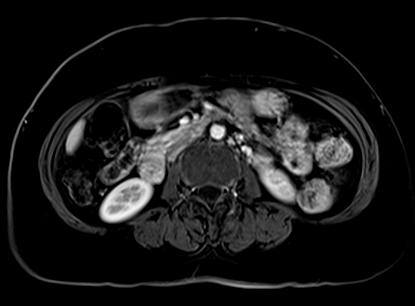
MRI of the liver, axial image.
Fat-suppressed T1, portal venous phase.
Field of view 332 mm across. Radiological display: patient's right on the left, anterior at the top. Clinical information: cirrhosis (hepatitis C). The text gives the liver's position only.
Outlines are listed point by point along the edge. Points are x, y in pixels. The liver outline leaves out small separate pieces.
Liver outline: 83,115 84,130 82,136 77,143 76,151 69,156 65,151 65,144 69,135 69,130 71,126.